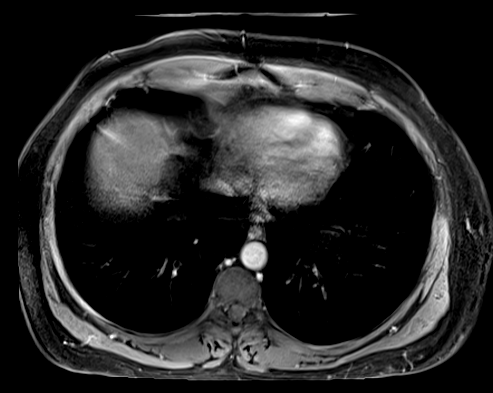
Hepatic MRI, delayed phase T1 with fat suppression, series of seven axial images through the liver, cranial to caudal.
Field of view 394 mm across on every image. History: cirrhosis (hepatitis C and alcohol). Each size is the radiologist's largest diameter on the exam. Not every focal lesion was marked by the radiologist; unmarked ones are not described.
Image 1 of 7
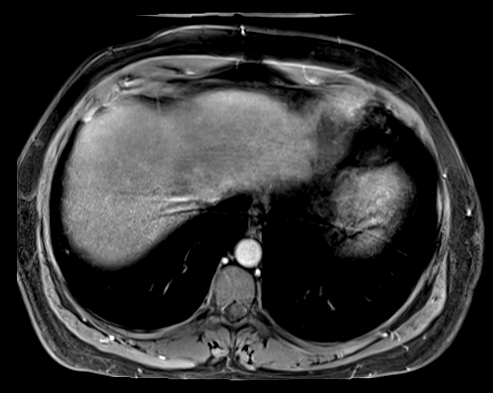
Image 2 of 7
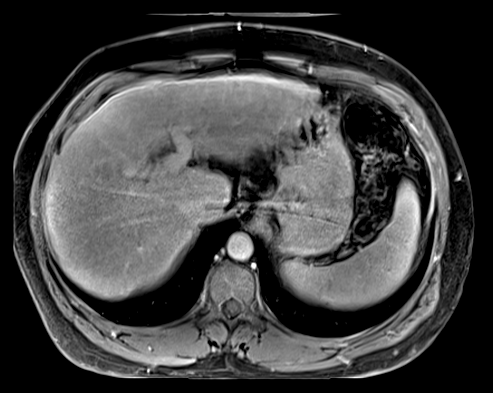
Image 3 of 7: A segment 8 nodule washes out in the delayed phase.
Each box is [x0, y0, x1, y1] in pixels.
Bounding box of the nodule in segment 8: [87, 157, 119, 192].
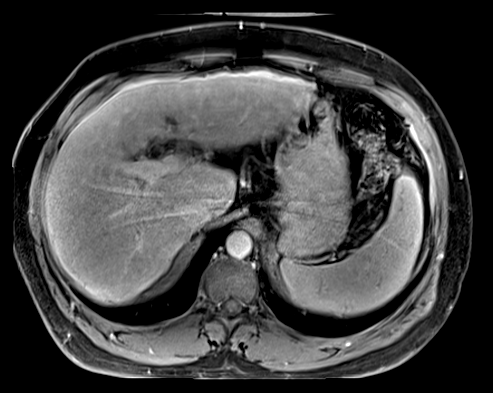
Image 4 of 7: The nodule in segment 8 is seen again. Position of the nodule in segment 8: [82, 167, 111, 191].
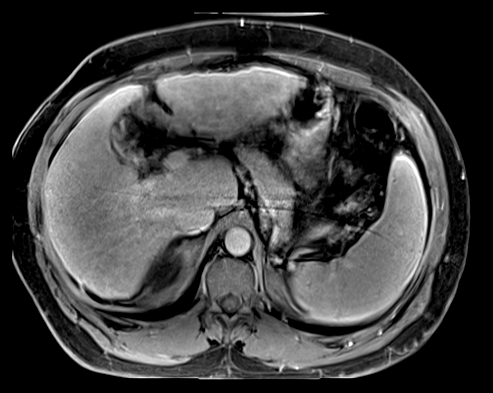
Image 5 of 7
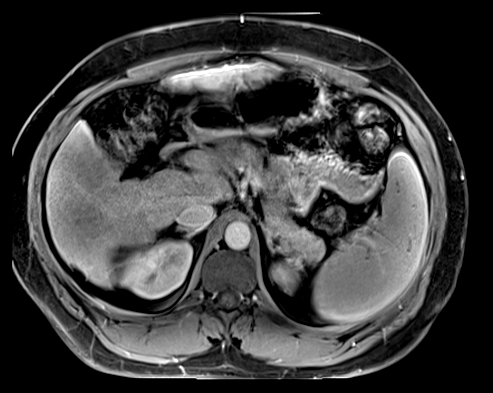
Image 6 of 7
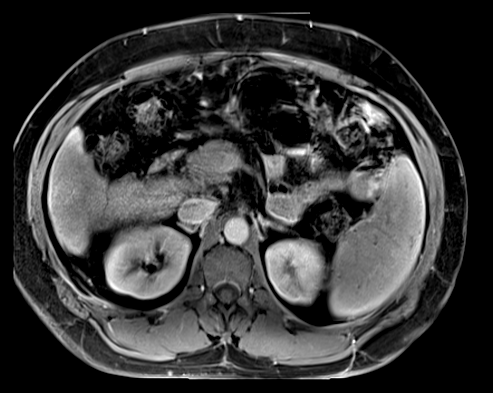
Image 7 of 7
- Findings: The nodule of 11 mm in segment 6 has no correlate in the delayed phase. The nodule in segment 5 has no correlate in the delayed phase.
- Impression: Three lesions marked on this exam: nodule of 11 mm in segment 6, LR-3, presumed dysplastic nodule; nodule in segment 8, LR-5, HCC by imaging; nodule in segment 5, LR-3, presumed dysplastic nodule. Single tumor, early stage by the Barcelona criteria. The radiologist recorded moderate cirrhotic distortion.